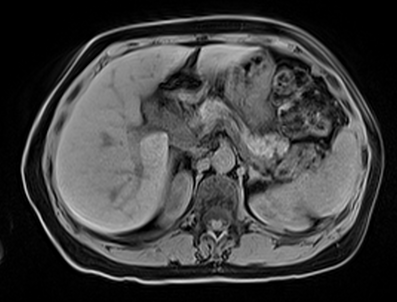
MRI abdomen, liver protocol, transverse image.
Pre-contrast T1 with fat suppression.
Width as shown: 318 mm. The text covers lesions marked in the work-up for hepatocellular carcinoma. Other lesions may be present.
FINDINGS: A lesion of 14 mm in segment VI is seen. It has low signal on pre-contrast T1.
Summary: On the whole exam it was read as LR-M (probably or definitely malignant, not specific for HCC). Biopsy showed moderately differentiated hepatocellular carcinoma.